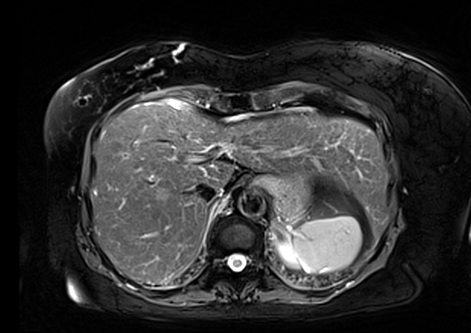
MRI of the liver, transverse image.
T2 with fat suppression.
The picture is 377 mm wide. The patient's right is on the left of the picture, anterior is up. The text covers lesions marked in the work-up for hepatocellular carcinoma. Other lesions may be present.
FINDINGS: A lesion of 1.6 cm in segment 8 is seen. It has high signal on T2.
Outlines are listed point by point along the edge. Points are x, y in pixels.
The outline of the lesion runs through (159, 188) (165, 189) (167, 194) (166, 200) (157, 198).
Conclusion: Recorded as hepatocellular carcinoma.